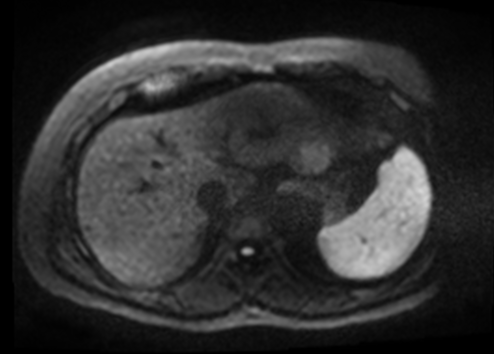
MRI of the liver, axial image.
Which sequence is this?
Diffusion-weighted, high b-value (b = 800).
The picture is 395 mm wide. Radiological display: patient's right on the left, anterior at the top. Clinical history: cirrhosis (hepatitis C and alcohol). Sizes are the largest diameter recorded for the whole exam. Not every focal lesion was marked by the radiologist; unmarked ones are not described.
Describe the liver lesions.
There is a 37 mm mass in segment 2. It is hyperintense on high b-value diffusion. This slice passes off its center.
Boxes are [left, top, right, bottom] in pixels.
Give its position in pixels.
Bounding box of the mass: [300, 142, 328, 169].
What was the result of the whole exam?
On the whole exam it was read as LR-5 (definitely HCC). Diagnosed as hepatocellular carcinoma on imaging.